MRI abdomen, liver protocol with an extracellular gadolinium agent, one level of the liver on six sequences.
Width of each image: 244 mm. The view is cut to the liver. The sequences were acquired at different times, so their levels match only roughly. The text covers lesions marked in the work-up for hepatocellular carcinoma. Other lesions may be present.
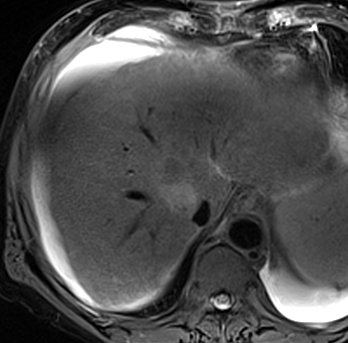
(1/6) Fat-suppressed T2. A 28 mm observation in segment 8 is mildly hyperintense on T2.
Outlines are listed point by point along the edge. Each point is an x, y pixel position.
The outline of the 28 mm observation in segment 8 runs through 183,184 188,184 194,190 194,195 196,197 196,208 190,218 185,218 176,214 160,198 160,188 162,186 178,187.
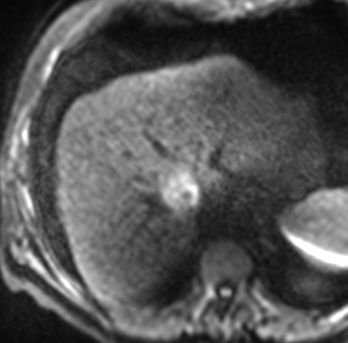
(2/6) DWI at high b-value (b = 800). The 28 mm observation in segment 8 is markedly hyperintense on high b-value diffusion. The outline of the 28 mm observation in segment 8 runs through 180,175 190,175 199,188 197,204 193,207 186,207 183,209 171,207 165,198 165,190 169,186 171,180.
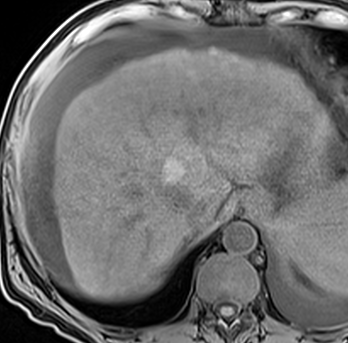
(3/6) Unenhanced T1 fat-sat. The 28 mm observation in segment 8 has low signal on pre-contrast T1. The outline of the 28 mm observation in segment 8 runs through 179,183 183,183 193,191 193,204 183,212 176,210 166,197 167,186 174,186.
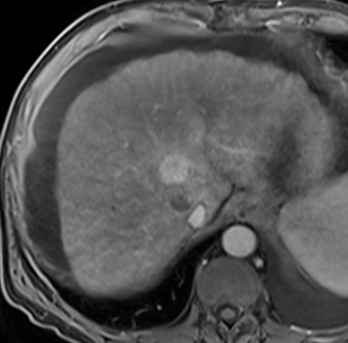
(4/6) Fat-suppressed T1, arterial phase. The 28 mm observation in segment 8 has nearly the same signal as the liver in the arterial phase. The outline of the 28 mm observation in segment 8 runs through 183,183 188,183 190,185 193,196 193,205 188,211 179,212 173,209 165,199 164,189 171,184.
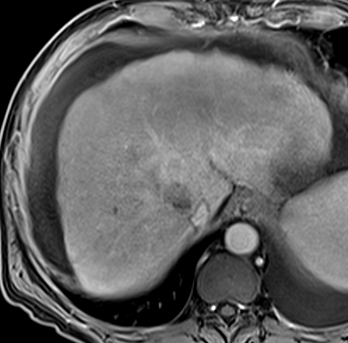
(5/6) T1 fat-sat after contrast, portal venous phase. The 28 mm observation in segment 8 is darker than the liver in the portal venous phase. The outline of the 28 mm observation in segment 8 runs through 176,184 185,186 192,195 193,209 190,215 178,214 171,209 164,200 166,191.
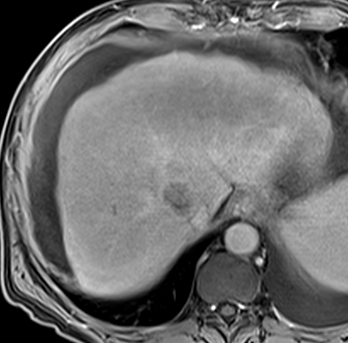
(6/6) Delayed phase T1 with fat suppression. The 28 mm observation in segment 8 is darker than the liver in the delayed phase. The outline of the 28 mm observation in segment 8 runs through 171,183 185,183 187,187 187,199 190,203 190,210 187,215 176,214 167,201 166,188.
Reading: An enhancing capsule was recorded for this lesion. Arterial phase hyperenhancement was recorded for this lesion but is not obvious on these images.
IMPRESSION: Observation of 28 mm in segment 8. Also recorded: necrosis. LR-5 (definitely HCC). Tissue diagnosis: HCC. A further observation of 24 mm in segment 8 is also in view (LR-5, biopsy-proven HCC).